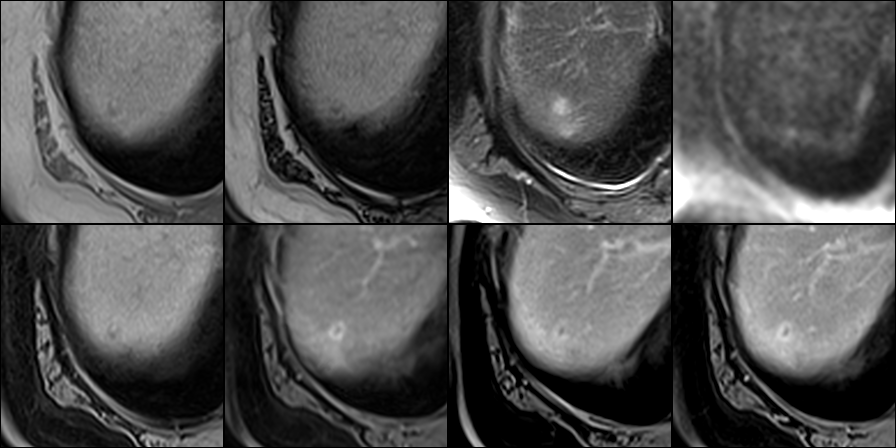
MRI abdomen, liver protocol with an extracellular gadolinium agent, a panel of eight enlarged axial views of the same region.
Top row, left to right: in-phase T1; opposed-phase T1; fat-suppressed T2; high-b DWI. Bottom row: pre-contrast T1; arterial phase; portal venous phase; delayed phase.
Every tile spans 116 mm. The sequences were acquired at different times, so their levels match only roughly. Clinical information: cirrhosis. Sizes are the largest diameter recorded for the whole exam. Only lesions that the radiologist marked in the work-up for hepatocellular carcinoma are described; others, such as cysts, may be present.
Findings: A 12 mm lesion in segment VII is seen. It is hyperintense on T2. It is hypointense on pre-contrast T1. It enhances more than the liver in the arterial phase. It does not wash out in the portal venous phase and has an enhancing capsule. It stays brighter than the liver in the delayed phase (no washout). It is not visible on high b-value diffusion.
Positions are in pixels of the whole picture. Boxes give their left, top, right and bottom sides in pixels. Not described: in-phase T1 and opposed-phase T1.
Position of the lesion on the delayed phase tile: left=779, top=322, right=792, bottom=341.
Summary: 12 mm lesion in segment VII. Major features: arterial phase hyperenhancement and an enhancing capsule. LI-RADS LR-4. The radiologist's working diagnosis was a dysplastic nodule.